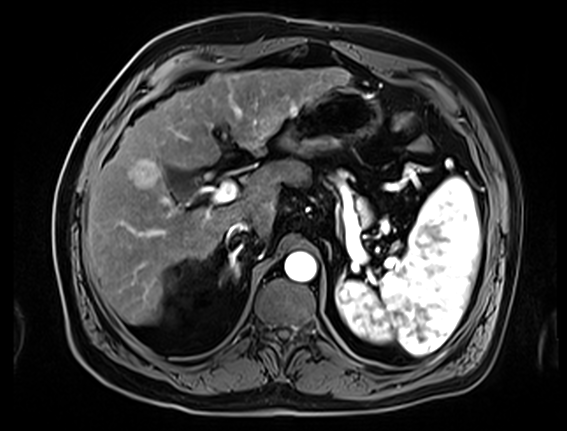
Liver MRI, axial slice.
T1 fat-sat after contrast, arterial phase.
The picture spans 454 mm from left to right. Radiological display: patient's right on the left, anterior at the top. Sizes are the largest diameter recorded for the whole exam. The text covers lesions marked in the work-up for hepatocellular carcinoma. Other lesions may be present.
This image shows a 48 mm segment 5 observation. It shows arterial phase hyperenhancement. It is cut away from its widest part here. On the whole exam it was read as LR-5, definitely HCC. Biopsy: well differentiated hepatocellular carcinoma.